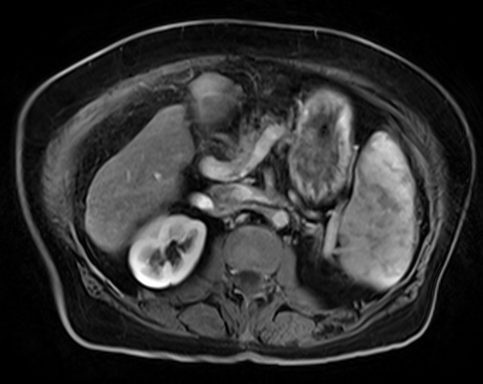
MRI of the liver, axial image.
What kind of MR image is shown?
Fat-suppressed T1, arterial phase.
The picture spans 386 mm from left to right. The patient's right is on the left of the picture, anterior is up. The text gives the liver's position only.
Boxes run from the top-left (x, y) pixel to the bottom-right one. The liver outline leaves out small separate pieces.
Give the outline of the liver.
The liver lies within (86, 107) to (189, 250). A separate part of the liver in this plane: (193, 75) to (222, 115).